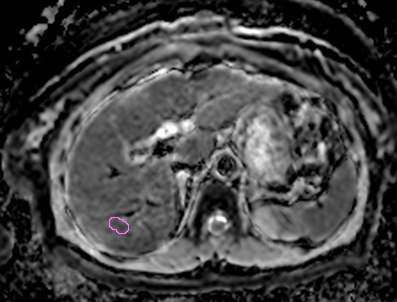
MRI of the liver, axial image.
ADC map.
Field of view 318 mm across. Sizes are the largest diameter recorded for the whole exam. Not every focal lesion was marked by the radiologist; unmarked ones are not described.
FINDINGS: This image shows a 14 mm segment VI lesion. It can be seen on the ADC map.
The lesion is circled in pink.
Conclusion: On the whole exam it was read as LR-M (probably or definitely malignant, not specific for HCC). Biopsy showed moderately differentiated hepatocellular carcinoma.